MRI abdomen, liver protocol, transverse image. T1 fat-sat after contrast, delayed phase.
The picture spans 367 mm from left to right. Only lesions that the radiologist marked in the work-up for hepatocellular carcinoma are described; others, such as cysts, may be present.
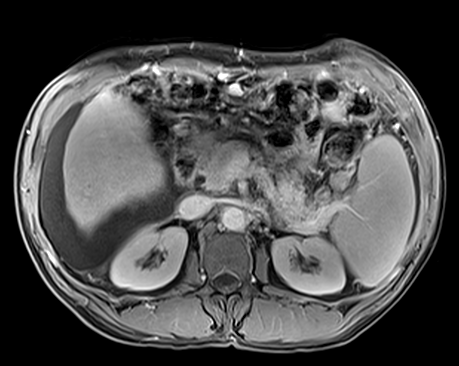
Description: This image shows a 1.8 cm segment 5 lesion. It is darker than the liver in the delayed phase (washout). It is cut away from its widest part here. An enhancing capsule in the delayed phase was recorded for this lesion.